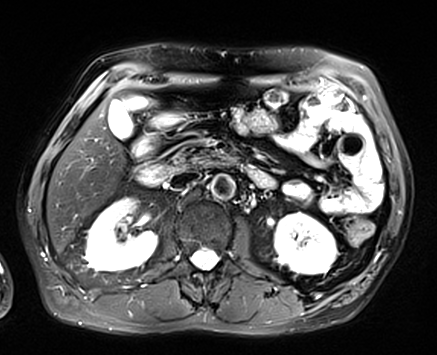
MRI of the liver, transverse image.
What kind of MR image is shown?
Fat-suppressed T2.
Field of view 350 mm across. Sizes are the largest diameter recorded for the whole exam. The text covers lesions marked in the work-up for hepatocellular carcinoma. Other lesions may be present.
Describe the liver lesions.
No hepatocellular carcinoma was diagnosed in this patient. Chronic liver disease without cirrhosis.
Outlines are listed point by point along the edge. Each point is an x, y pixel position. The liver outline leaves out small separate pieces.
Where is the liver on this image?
The outline of the liver runs through 101,106 103,106 103,114 105,116 105,128 109,135 118,144 120,144 120,149 123,153 123,167 121,169 120,176 115,181 114,187 95,207 79,220 63,250 59,250 55,243 54,234 49,223 49,190 51,188 55,172 66,153.